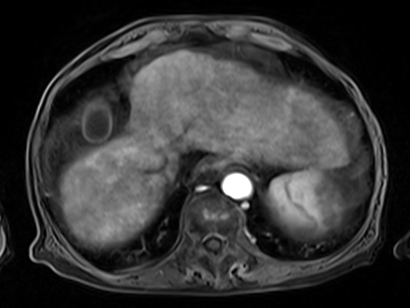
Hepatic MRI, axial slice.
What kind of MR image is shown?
Arterial phase T1 with fat suppression.
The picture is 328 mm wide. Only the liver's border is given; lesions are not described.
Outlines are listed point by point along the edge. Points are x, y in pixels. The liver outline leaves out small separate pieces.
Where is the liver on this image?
Liver outline: (174, 51) (190, 51) (210, 58) (215, 58) (224, 63) (238, 65) (251, 72) (262, 82) (281, 89) (292, 90) (313, 98) (324, 106) (332, 121) (343, 135) (347, 156) (346, 160) (344, 163) (338, 165) (295, 167) (264, 162) (223, 150) (190, 148) (183, 151) (177, 157) (172, 179) (167, 171) (169, 157) (164, 155) (158, 167) (145, 168) (142, 171) (143, 174) (148, 176) (159, 177) (163, 181) (163, 185) (157, 205) (141, 225) (124, 239) (113, 243) (94, 243) (86, 240) (76, 233) (66, 213) (63, 200) (63, 185) (65, 178) (68, 172) (77, 163) (106, 148) (125, 133) (132, 120) (131, 97) (136, 79) (149, 65).